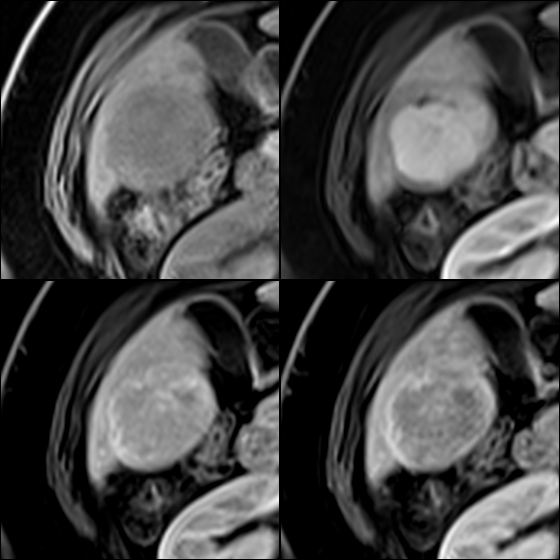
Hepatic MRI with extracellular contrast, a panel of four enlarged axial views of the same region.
Tiles from left to right. Upper row: pre-contrast T1; arterial phase. Lower row: portal venous phase; delayed phase.
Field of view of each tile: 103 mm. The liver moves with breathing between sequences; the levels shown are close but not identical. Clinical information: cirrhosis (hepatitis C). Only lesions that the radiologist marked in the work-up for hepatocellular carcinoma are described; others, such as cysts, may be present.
- Findings: There is a 47 mm segment 5 lesion. It is hypointense on pre-contrast T1. It shows arterial phase hyperenhancement. It is about isointense to the liver in the portal venous phase and has an enhancing capsule. It shows washout in the delayed phase.
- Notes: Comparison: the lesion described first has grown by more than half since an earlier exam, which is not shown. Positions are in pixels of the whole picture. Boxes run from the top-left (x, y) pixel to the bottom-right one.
- Position: Position of the lesion on the portal venous phase tile: (110, 366) to (212, 468).
- Impression: 47 mm segment 5 lesion. Further features on the exam: mosaic architecture. LI-RADS category LR-5 (definitely HCC). Tissue diagnosis: well differentiated HCC.